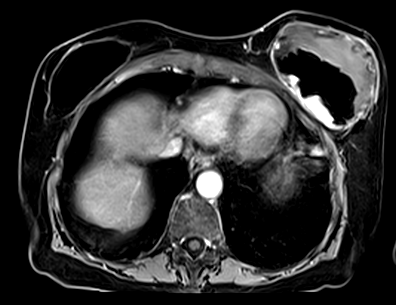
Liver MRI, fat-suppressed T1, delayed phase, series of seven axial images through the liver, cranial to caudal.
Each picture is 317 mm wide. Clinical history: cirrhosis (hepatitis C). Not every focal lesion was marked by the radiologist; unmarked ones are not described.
Image 1 of 7
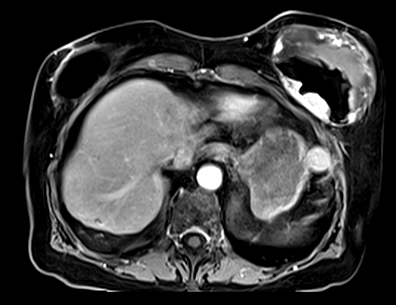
Image 2 of 7
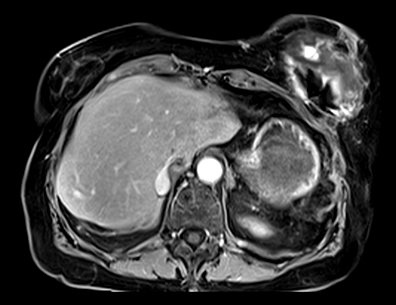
Image 3 of 7
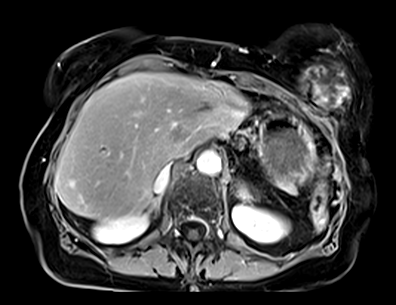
Image 4 of 7
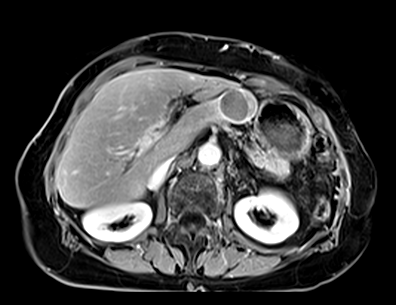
Image 5 of 7: A 32 mm lesion in the liver shows washout in the delayed phase and is bordered by an enhancing capsule.
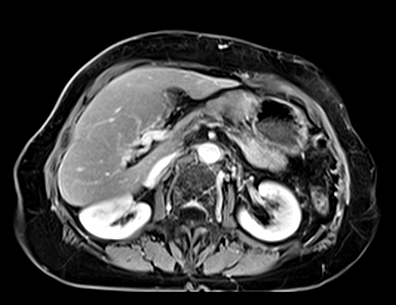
Image 6 of 7: The lesion is seen again.
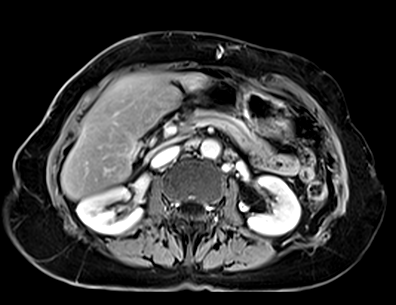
Image 7 of 7
{"impression": "Marked on the whole exam (one): 32 mm lesion in the liver, LR-5, biopsy-proven HCC. Recorded pattern: single tumor; Barcelona criteria: early stage. Background liver as recorded for the exam: mild cirrhotic distortion."}